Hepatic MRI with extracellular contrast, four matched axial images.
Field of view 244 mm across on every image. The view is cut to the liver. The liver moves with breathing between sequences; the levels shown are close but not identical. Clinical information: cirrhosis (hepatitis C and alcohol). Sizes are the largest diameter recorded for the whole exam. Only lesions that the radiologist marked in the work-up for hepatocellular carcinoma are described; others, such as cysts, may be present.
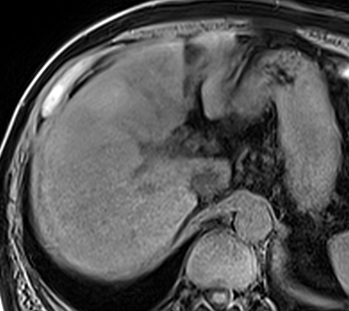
1. Fat-suppressed T1 before contrast. The 9 mm segment VIII nodule has no correlate on pre-contrast T1.
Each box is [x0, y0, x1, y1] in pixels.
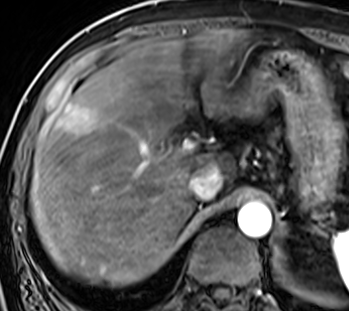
2. Arterial phase T1 with fat suppression. The 9 mm nodule in segment VIII is hyperenhancing in the arterial phase. Position of the 9 mm nodule in segment VIII: [90, 185, 100, 194].
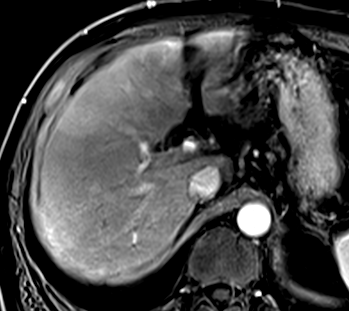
3. T1 fat-sat after contrast, portal venous phase. The 9 mm nodule in segment VIII has nearly the same signal as the liver in the portal venous phase and has no enhancing capsule. Position of the 9 mm nodule in segment VIII: [90, 184, 100, 194].
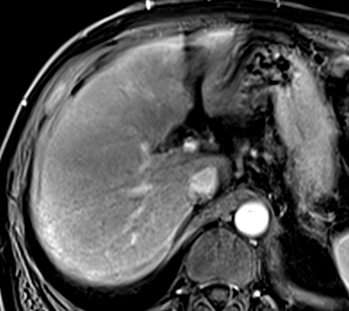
4. Delayed phase T1 with fat suppression. The 9 mm nodule in segment VIII cannot be told from the liver in the delayed phase.
Description: Washout in the portal venous phase was recorded for this lesion and is subtle at most on these images.
IMPRESSION: 9 mm nodule in segment VIII. Major features: arterial phase hyperenhancement and washout. LI-RADS category LR-4 (probably HCC). Recorded as a presumed dysplastic nodule; not diagnosed as HCC. A further mass of 3.5 cm in segment VIII is also in view (LR-5, biopsy-proven HCC).